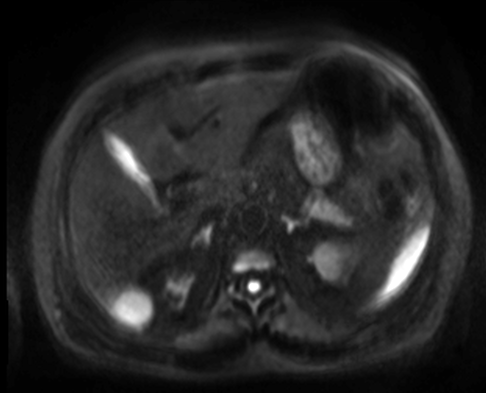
Hepatic MRI, axial image.
DWI at high b-value, b600.
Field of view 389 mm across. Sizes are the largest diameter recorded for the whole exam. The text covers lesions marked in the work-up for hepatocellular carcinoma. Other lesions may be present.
This image shows a 50 mm lesion in segments VI and VII. It is markedly hyperintense on high b-value diffusion. This slice passes off its center. On the whole exam it was read as LI-RADS category LR-5 (definitely HCC). HCC by imaging criteria.